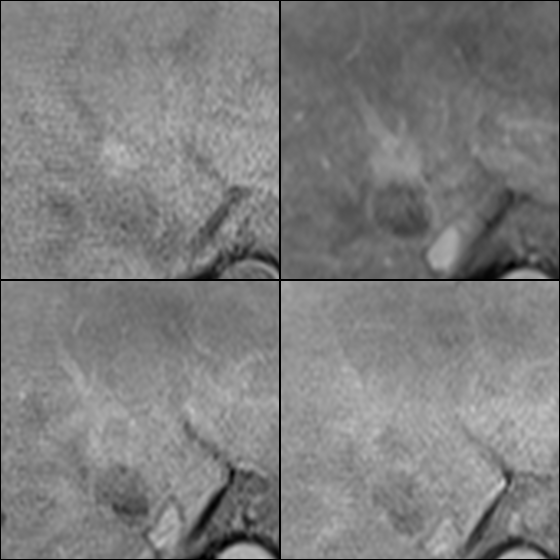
MRI of the liver with an extracellular gadolinium agent, four enlarged views of one part of the liver in one picture.
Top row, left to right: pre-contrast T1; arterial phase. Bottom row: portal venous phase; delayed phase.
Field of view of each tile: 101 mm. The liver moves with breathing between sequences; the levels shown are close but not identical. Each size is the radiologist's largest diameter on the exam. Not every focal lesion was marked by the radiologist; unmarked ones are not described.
A 24 mm segment VIII nodule is seen. It is hyperintense on pre-contrast T1. It is hyperintense in the arterial phase. It has nearly the same signal as the liver in the portal venous phase and is bordered by an enhancing capsule. It washes out in the delayed phase. LI-RADS LR-5. Biopsy showed hepatocellular carcinoma. Another marked finding is a 28 mm nodule in segment VIII (LR-5, biopsy-proven HCC).